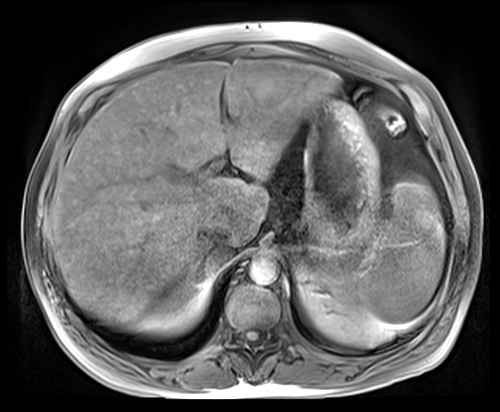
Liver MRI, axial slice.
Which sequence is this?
Pre-contrast T1 with fat suppression.
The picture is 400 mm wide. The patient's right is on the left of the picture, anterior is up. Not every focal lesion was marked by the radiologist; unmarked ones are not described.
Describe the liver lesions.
This image shows an observation of 42 mm in segment III. It has nearly the same signal as the liver on pre-contrast T1. This slice passes off its center.
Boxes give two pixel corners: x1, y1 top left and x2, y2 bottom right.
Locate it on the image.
The observation lies within x1=246 y1=69 x2=283 y2=103.